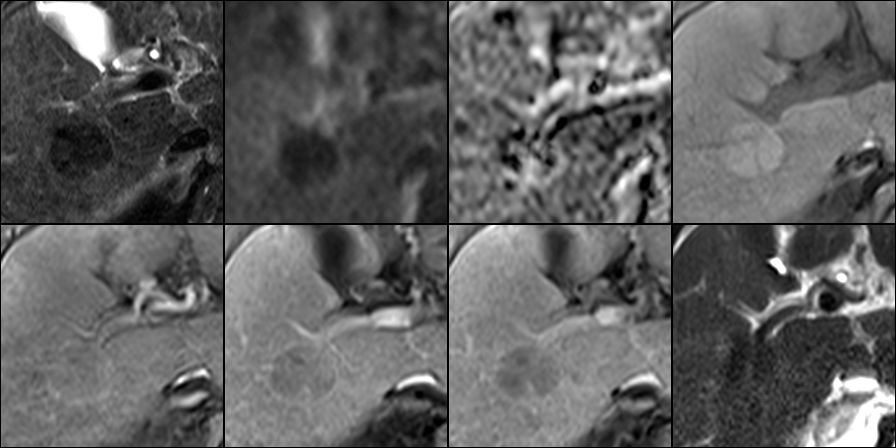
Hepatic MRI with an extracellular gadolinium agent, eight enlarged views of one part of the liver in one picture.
Tiles from left to right. Upper row: fat-suppressed T2; high-b DWI; ADC map; pre-contrast T1. Lower row: arterial phase; portal venous phase; delayed phase; T2 HASTE.
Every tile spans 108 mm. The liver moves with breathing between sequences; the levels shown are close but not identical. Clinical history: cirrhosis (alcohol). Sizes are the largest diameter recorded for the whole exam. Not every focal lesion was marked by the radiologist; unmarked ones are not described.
This image shows a 34 mm segment V mass. It is hypointense on T2. It can be seen on high b-value diffusion. It is visible on the ADC map. It is brighter than the liver on pre-contrast T1. It is about isointense to the liver in the arterial phase. It shows washout in the portal venous phase. It is darker than the liver in the delayed phase (washout). The radiologist also recorded an enhancing capsule. Arterial phase hyperenhancement was recorded for this lesion but is not obvious on these views.
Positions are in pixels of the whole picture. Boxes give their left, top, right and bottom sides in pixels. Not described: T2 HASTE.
On the delayed phase tile, the mass lies within left=494, top=343, right=560, bottom=398. Major features: arterial phase hyperenhancement, washout and an enhancing capsule. Further features on the exam: nodule-in-nodule architecture and fat in the lesion. LI-RADS LR-5. Tissue diagnosis: well differentiated HCC.